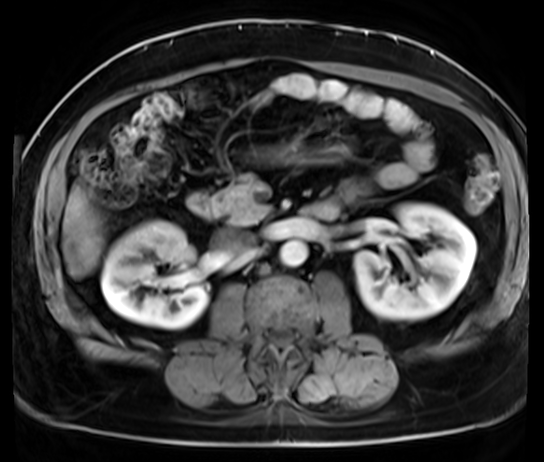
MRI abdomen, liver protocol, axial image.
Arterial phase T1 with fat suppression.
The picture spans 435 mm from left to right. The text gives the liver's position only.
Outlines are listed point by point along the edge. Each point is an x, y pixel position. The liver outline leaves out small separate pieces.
The liver's border passes through (79, 187) (87, 193) (91, 202) (98, 209) (103, 218) (105, 242) (95, 264) (84, 274) (76, 275) (69, 268) (66, 257) (66, 224) (69, 206) (76, 188).